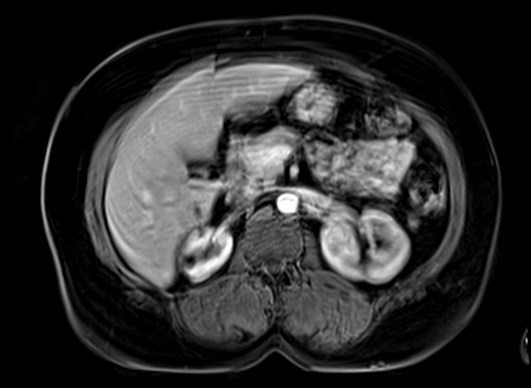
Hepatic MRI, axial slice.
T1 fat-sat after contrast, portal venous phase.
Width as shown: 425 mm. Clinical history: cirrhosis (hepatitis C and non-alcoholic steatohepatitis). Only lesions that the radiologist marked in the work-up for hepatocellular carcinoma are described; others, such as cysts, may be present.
{"findings": "Lesion of 30 mm in segment 7. It washes out in the portal venous phase and has no enhancing capsule. This slice passes off its center.",
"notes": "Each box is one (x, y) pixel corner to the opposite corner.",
"position": "Bounding box of the lesion: (182, 205) to (202, 226).", "impression": "With all sequences, the radiologist's category is LI-RADS LR-5. Tissue diagnosis: well differentiated HCC."}